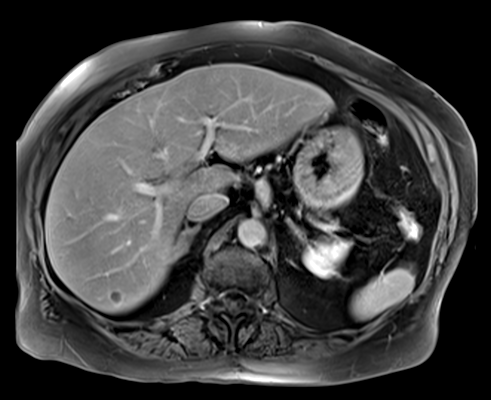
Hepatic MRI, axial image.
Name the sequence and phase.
Fat-suppressed T1, delayed phase.
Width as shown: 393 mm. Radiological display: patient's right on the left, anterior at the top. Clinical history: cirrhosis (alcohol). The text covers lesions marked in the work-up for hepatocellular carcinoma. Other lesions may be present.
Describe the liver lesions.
This image shows a nodule of 16 mm in segment 7. It washes out in the delayed phase and has an enhancing capsule.
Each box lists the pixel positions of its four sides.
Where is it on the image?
The nodule lies within left=109, top=289, right=122, bottom=306.
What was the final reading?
With all sequences, the radiologist's category is LI-RADS LR-5. HCC by imaging criteria.